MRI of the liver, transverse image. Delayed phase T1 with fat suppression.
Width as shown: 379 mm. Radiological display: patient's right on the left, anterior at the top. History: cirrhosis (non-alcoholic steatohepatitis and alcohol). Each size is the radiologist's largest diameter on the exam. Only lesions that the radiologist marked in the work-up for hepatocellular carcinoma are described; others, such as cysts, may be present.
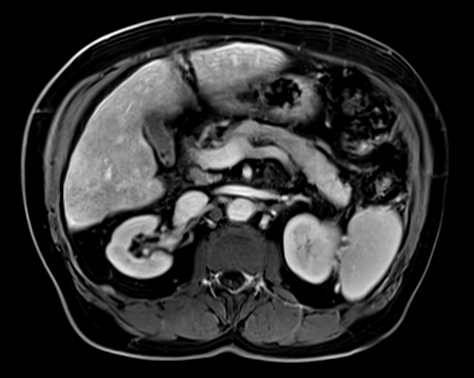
FINDINGS: There is a 63 mm mass in segments 5, 6, 7 and 8. It stays brighter than the liver in the delayed phase (no washout) and shows no capsule. It is cut away from its widest part here.
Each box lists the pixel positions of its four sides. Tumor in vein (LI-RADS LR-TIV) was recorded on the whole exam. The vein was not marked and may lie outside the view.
Bounding box of the mass: left=66, top=156, right=101, bottom=190.
Summary: Biopsy: hepatocellular carcinoma.